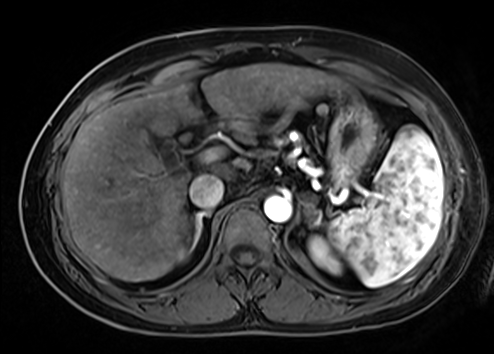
MRI of the liver, axial image.
T1 fat-sat after contrast, arterial phase.
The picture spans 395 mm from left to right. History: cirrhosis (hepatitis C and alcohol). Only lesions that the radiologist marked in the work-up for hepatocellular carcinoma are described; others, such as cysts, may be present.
A 6 mm segment VI lesion is seen. It shows arterial phase hyperenhancement. It is cut away from its widest part here. Reading of the full exam: LR-4, probably HCC. Recorded as a presumed dysplastic nodule; not diagnosed as HCC.